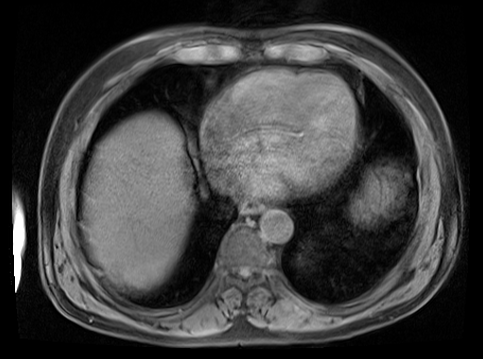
MRI of the liver, fat-suppressed T1 before contrast, series of seven axial images through the liver, cranial to caudal.
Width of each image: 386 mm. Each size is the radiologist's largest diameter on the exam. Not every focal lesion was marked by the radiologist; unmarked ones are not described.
Image 1 of 7
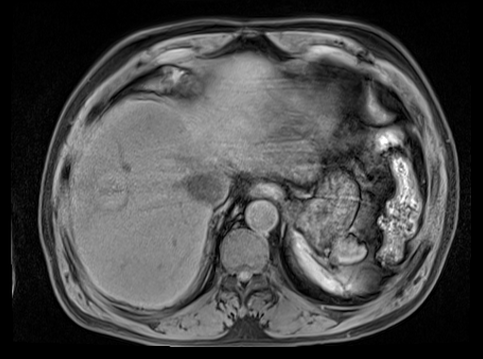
Image 2 of 7: A lesion of 37 mm in segment 8 is about isointense to the liver on pre-contrast T1.
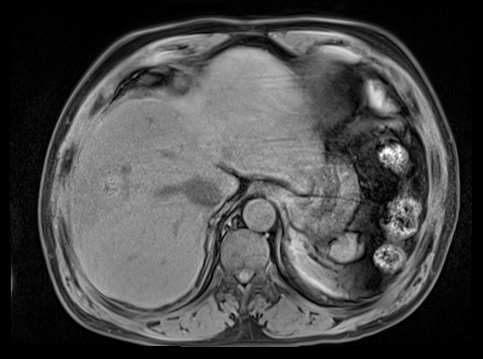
Image 3 of 7: A lesion of 21 mm in segment 8 has nearly the same signal as the liver on pre-contrast T1. The 37 mm lesion in segment 8 is seen again.
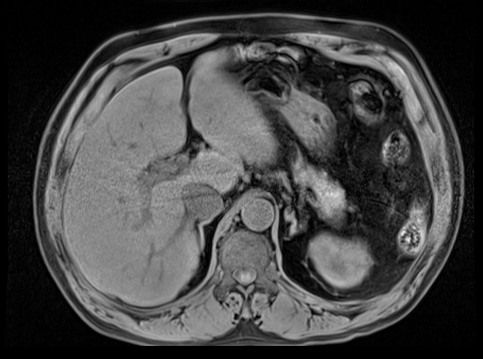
Image 4 of 7
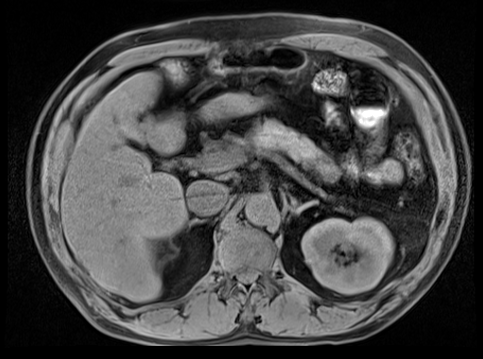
Image 5 of 7
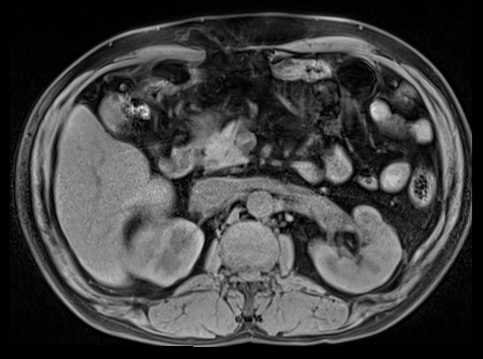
Image 6 of 7
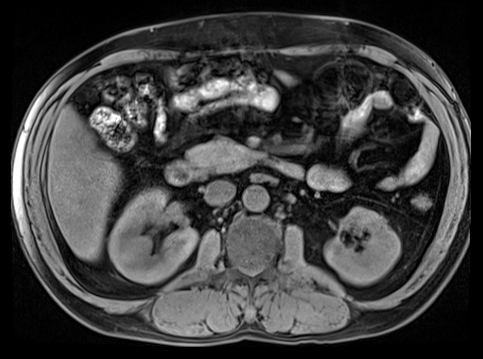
Image 7 of 7
IMPRESSION: Two lesions marked on this exam: lesion of 37 mm in segment 8, LR-5, biopsy-proven HCC; 21 mm segment 8 lesion, LR-5, HCC by imaging. Multiple tumors, beyond early stage by the Barcelona criteria. Background: cirrhosis. Background liver as recorded for the exam: moderate cirrhotic distortion.